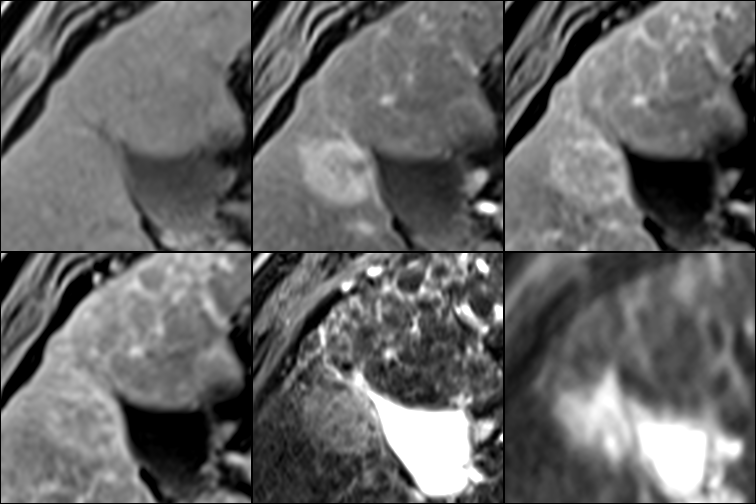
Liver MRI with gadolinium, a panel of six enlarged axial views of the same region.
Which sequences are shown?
Top row, left to right: pre-contrast T1; arterial phase; portal venous phase. Bottom row: delayed phase; fat-suppressed T2; high-b DWI.
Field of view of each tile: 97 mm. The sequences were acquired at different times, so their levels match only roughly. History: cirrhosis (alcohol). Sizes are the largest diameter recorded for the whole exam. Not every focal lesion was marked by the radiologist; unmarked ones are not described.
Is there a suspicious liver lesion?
A 48 mm mass in segment V is seen. It enhances more than the liver in the arterial phase. It is brighter than the liver in the portal venous phase and has an enhancing capsule. It is about isointense to the liver in the delayed phase. It is mildly hyperintense on T2. It is much brighter than the liver on high b-value diffusion. It cannot be told from the liver on pre-contrast T1. The radiologist also recorded washout, which is at most subtle on these views. It is cut away from its widest part on these views.
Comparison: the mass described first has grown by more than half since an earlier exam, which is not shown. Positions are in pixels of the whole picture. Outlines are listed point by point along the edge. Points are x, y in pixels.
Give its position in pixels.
Outline of the mass on the delayed phase tile: 77,372 85,372 97,384 97,388 119,406 119,443 111,451 88,451 66,444 58,440 47,425 51,402. Outline of the mass on the fat-suppressed T2 tile: 317,387 325,390 356,390 367,398 380,427 380,441 371,452 340,454 324,449 308,438 302,424 302,409 305,399.
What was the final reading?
48 mm mass in segment V. Major LI-RADS features recorded: arterial phase hyperenhancement, washout, an enhancing capsule and threshold growth. LI-RADS LR-5. Biopsy showed well differentiated hepatocellular carcinoma.